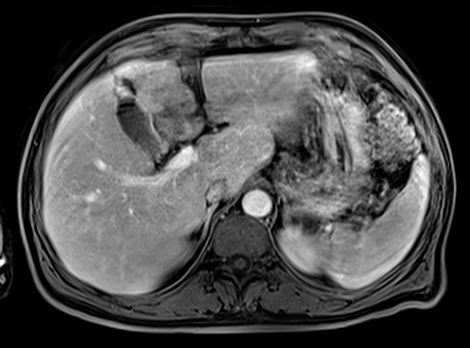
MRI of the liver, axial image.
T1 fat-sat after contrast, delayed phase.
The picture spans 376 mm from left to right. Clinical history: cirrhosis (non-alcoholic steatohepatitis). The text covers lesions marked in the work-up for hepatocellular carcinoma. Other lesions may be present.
Conclusion: No hepatocellular carcinoma was diagnosed in this patient.